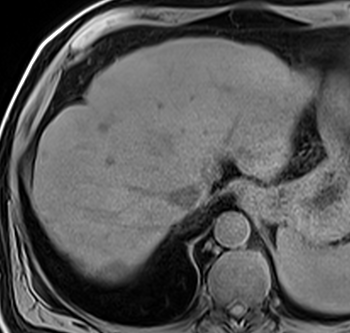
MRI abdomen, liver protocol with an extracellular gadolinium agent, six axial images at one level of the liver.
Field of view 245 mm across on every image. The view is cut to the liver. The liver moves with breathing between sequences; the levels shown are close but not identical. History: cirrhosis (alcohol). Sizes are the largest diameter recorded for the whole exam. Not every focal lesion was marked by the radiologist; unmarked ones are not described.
Image 1 of 6: Pre-contrast T1 with fat suppression. A 1.5 cm segment VII lesion has low signal on pre-contrast T1.
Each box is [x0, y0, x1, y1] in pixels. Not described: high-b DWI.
Position of the lesion: [110, 261, 126, 275].
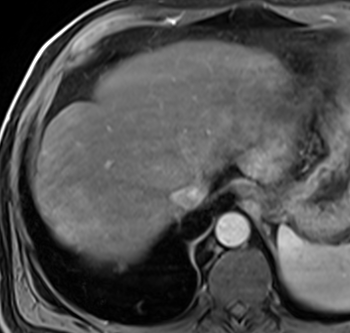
Image 2 of 6: Fat-suppressed T1, arterial phase. The lesion is darker than the liver in the arterial phase. Position of the lesion: [115, 260, 126, 270].
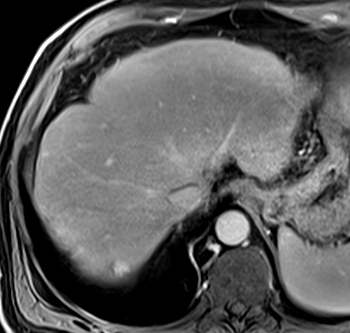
Image 3 of 6: Portal venous phase T1 with fat suppression. The lesion stays brighter than the liver in the portal venous phase (no washout) and has no enhancing capsule. Position of the lesion: [111, 259, 129, 275].
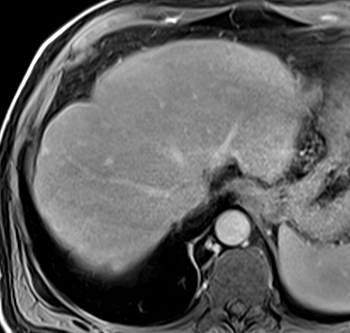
Image 4 of 6: Fat-suppressed T1, delayed phase. The lesion does not wash out in the delayed phase. Bounding box of the lesion: [109, 259, 122, 270].
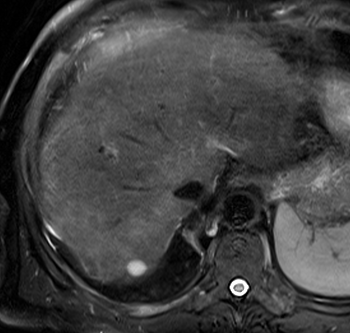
Image 5 of 6: T2 fat-sat. The lesion is much brighter than the liver on T2. Position of the lesion: [127, 259, 146, 275].
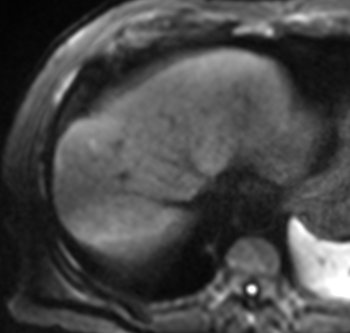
Image 6 of 6: DWI at high b-value (b = 600).
LR-2 (probably benign). Final label: hemangioma.